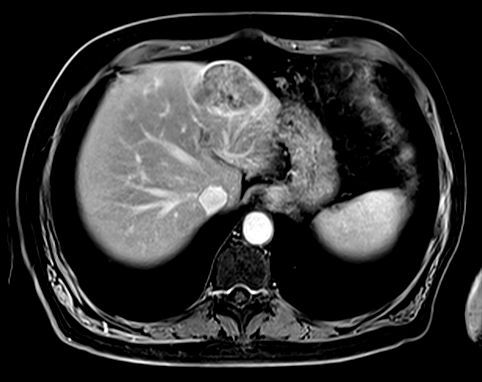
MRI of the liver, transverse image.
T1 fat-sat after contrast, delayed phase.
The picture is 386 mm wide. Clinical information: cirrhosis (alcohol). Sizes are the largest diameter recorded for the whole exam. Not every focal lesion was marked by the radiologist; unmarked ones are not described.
Findings: Lesion of 62 mm in segments 2 and 3. It washes out in the delayed phase. An enhancing capsule in the delayed phase was recorded for this lesion.
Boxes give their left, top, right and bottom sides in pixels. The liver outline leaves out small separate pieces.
Impression: On the whole exam it was read as LR-5 (definitely HCC). Diagnosed as hepatocellular carcinoma on imaging.
Bounding box of the liver: left=77, top=61, right=274, bottom=267.